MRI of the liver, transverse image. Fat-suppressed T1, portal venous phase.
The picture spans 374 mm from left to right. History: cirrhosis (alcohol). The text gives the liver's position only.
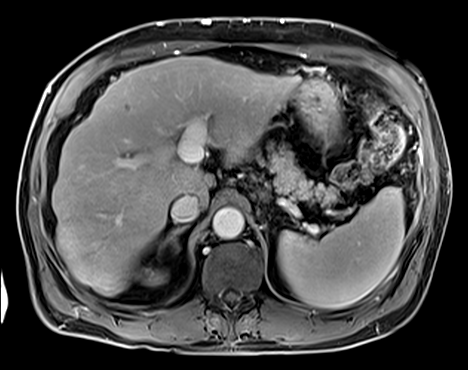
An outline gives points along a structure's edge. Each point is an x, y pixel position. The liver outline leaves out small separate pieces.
The outline of the liver runs through 172,60 218,62 269,80 298,80 298,82 275,108 242,155 230,162 225,157 225,148 211,138 211,127 207,115 197,113 191,114 187,118 178,136 166,144 157,157 194,167 207,180 205,187 206,203 201,206 201,195 194,188 177,194 168,204 162,230 153,242 134,259 123,285 115,291 103,292 95,285 83,282 75,274 63,256 60,247 60,219 56,211 56,190 60,181 63,154 72,135 93,119 100,102 115,86 128,78 133,72 142,71.